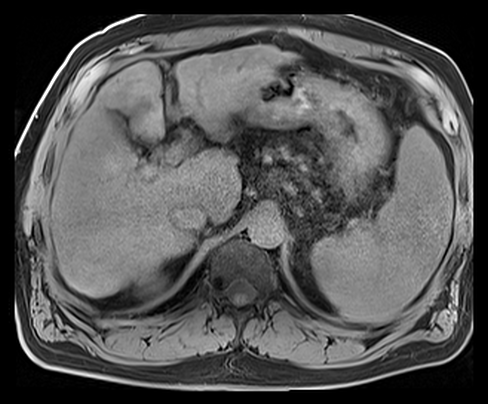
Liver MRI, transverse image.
Pre-contrast T1 with fat suppression.
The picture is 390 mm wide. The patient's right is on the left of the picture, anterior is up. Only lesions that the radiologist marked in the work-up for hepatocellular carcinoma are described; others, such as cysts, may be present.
An 18 mm segment V nodule is seen. It has high signal on pre-contrast T1.
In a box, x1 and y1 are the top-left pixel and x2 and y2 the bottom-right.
The nodule lies within x1=104 y1=155 x2=122 y2=171. Reading of the full exam: LR-3 (intermediate probability of malignancy). Biopsy: well differentiated hepatocellular carcinoma.